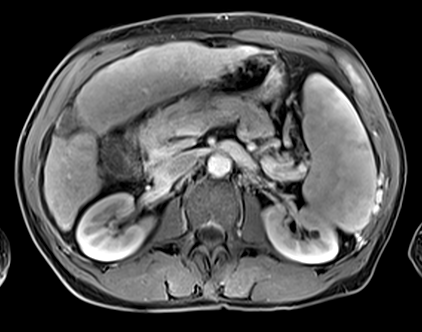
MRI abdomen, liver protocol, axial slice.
T1 fat-sat after contrast, portal venous phase.
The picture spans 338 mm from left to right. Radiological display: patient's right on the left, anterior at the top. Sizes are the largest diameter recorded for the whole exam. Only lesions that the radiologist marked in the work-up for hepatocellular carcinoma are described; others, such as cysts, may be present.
- Findings: This image shows a 29 mm nodule in segment V. It has nearly the same signal as the liver in the portal venous phase. The radiologist also recorded an enhancing capsule in the portal venous phase. Washout in the portal venous phase was recorded for this lesion and is subtle at most on this image.
- Impression: Reading of the full exam: LR-5, definitely HCC. Biopsy showed well differentiated hepatocellular carcinoma.